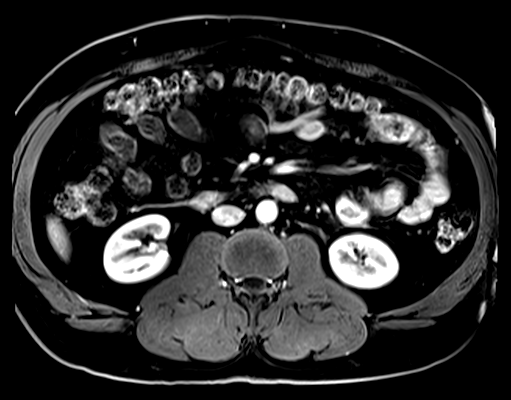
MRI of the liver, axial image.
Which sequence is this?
T1 fat-sat after contrast, portal venous phase.
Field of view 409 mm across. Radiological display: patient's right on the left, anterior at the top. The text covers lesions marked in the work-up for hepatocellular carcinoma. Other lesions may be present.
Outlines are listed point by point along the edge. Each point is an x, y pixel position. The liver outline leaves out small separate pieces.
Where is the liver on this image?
The liver's border passes through 51,221 59,226 64,232 69,246 67,256 62,256 49,234 49,223.